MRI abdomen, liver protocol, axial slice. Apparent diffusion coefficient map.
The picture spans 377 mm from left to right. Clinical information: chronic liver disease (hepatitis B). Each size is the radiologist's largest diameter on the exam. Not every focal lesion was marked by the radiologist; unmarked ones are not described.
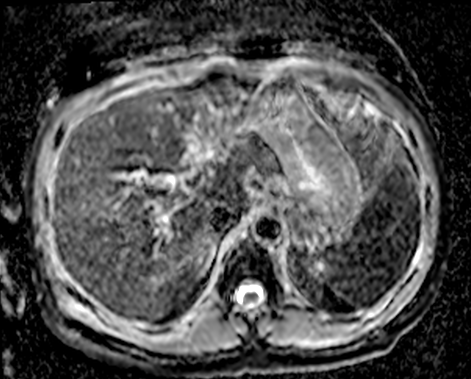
No hepatocellular carcinoma was diagnosed in this patient.